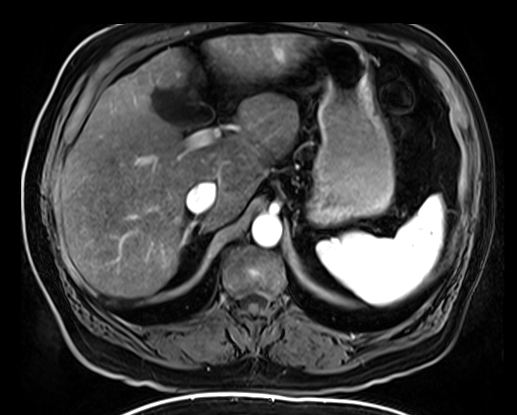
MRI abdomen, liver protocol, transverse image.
Arterial phase T1 with fat suppression.
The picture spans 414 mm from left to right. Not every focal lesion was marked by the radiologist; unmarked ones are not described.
Description: Nodule of 12 mm in segment III. It enhances more than the liver in the arterial phase.
Impression: Reading of the full exam: LI-RADS category LR-5 (definitely HCC). HCC by imaging criteria.